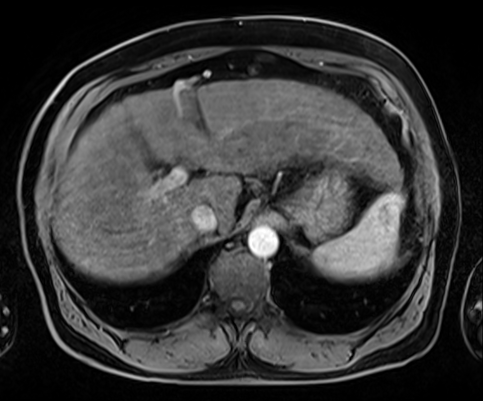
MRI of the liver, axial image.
Fat-suppressed T1, arterial phase.
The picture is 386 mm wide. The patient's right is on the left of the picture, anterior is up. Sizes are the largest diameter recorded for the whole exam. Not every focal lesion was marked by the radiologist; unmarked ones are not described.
This patient had no HCC. The liver is cirrhotic.